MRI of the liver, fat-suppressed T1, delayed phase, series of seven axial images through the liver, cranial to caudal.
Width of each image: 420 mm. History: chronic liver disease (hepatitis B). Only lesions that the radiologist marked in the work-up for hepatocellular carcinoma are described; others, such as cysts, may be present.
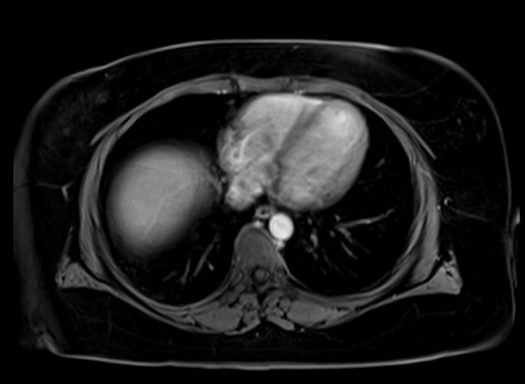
Image 1
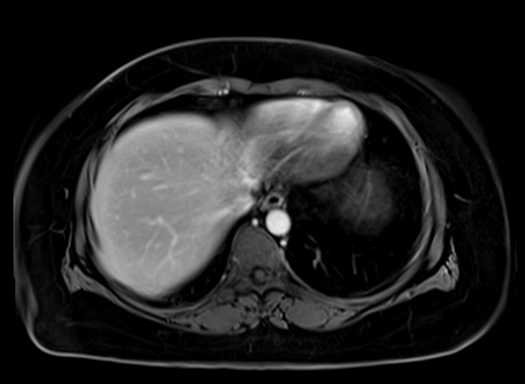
Image 2
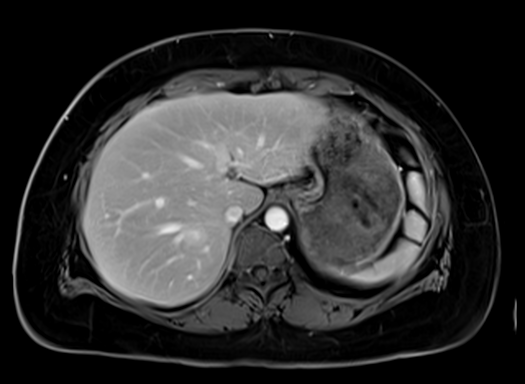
Image 3: A 21 mm lesion in segment VII is brighter than the liver in the delayed phase and shows no capsule.
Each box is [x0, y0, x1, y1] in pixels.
Position of the lesion in segment VII: [184, 225, 206, 247].
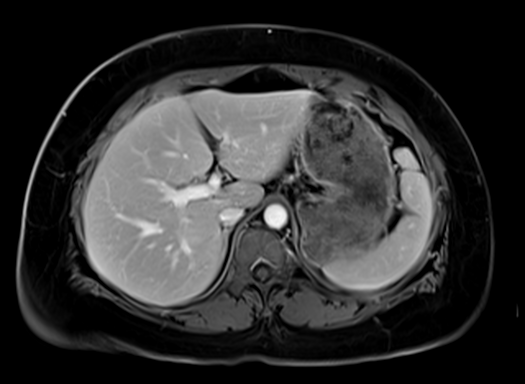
Image 4
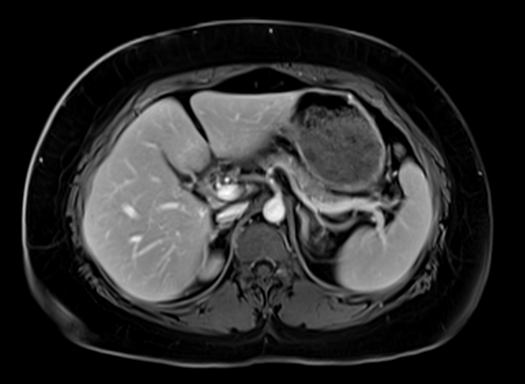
Image 5: A 14 mm segment V lesion remains hyperintense to the liver in the delayed phase without washout and has no enhancing capsule. The lesion in segment V lies within [199, 205, 209, 217].
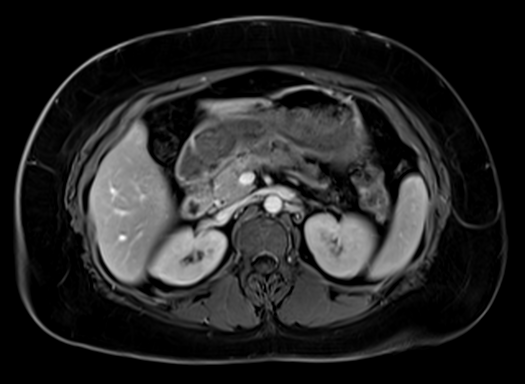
Image 6
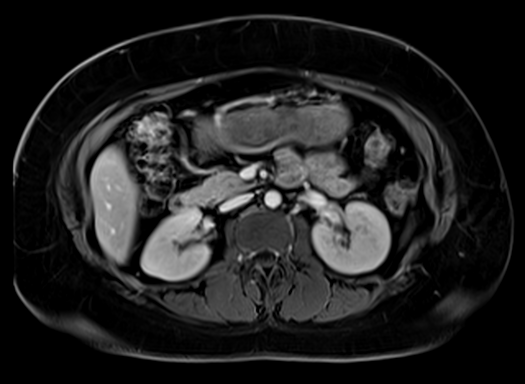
Image 7
{"impression": "Marked on the whole exam (two): lesion of 21 mm in segment VII, LR-5, biopsy-proven HCC; lesion of 14 mm in segment V, LR-2, hemangioma. Recorded pattern: single tumor; Barcelona criteria: early stage. The radiologist recorded no cirrhotic distortion."}